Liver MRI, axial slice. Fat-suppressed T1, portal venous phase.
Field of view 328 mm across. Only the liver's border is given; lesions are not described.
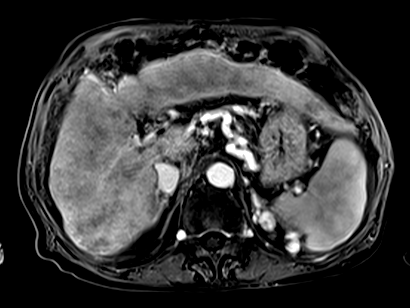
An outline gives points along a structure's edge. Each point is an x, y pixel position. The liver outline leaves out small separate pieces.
The outline of the liver runs through 194,52 206,52 238,66 268,69 291,80 315,95 337,117 353,127 352,132 330,129 320,120 305,116 294,105 270,95 230,92 170,103 158,110 148,111 133,120 133,146 136,151 147,148 176,126 184,129 190,141 190,148 184,154 184,159 175,162 159,159 150,161 156,186 163,194 159,212 151,223 143,226 112,251 96,251 75,242 68,232 62,206 51,188 51,171 54,152 81,83 86,77 90,77 105,93 112,94 126,78 136,77 145,68.